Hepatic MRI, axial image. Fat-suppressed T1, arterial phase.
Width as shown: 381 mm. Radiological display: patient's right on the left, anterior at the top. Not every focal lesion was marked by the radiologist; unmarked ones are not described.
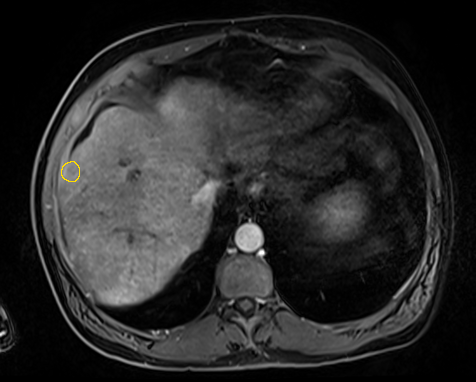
{"findings": "There is a lesion of 15 mm in segment VIII. It is about isointense to the liver in the arterial phase. Arterial phase hyperenhancement was recorded for this lesion but is not obvious on this image.",
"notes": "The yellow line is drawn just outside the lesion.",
"impression": "With all sequences, the radiologist's category is LI-RADS LR-5. Diagnosed as hepatocellular carcinoma on imaging."}